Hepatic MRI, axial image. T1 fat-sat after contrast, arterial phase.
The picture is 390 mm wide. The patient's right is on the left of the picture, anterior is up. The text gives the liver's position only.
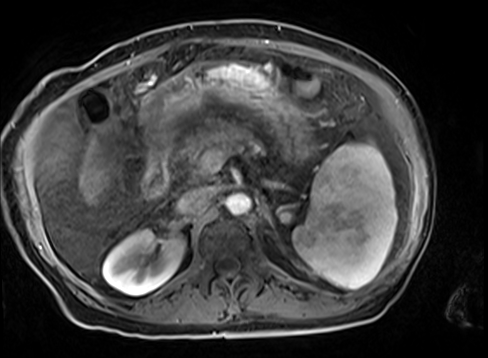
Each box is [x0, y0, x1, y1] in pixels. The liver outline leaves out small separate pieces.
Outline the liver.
The liver lies within [80, 154, 112, 203].